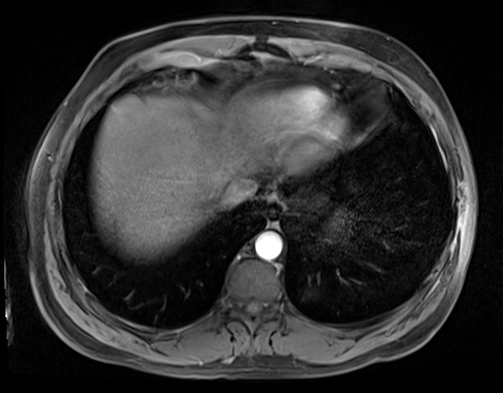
MRI abdomen, liver protocol, axial slice.
T1 fat-sat after contrast, arterial phase.
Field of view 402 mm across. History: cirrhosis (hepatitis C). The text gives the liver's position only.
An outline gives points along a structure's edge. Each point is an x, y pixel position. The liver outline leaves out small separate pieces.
Liver outline: 161,97 202,99 212,103 233,106 242,113 258,121 266,129 266,133 250,175 247,177 238,177 236,175 232,176 229,181 224,184 214,201 213,213 200,225 195,227 171,246 160,252 139,255 124,250 103,229 98,213 96,193 97,155 106,119 119,104 124,103 127,100 140,101 147,98.